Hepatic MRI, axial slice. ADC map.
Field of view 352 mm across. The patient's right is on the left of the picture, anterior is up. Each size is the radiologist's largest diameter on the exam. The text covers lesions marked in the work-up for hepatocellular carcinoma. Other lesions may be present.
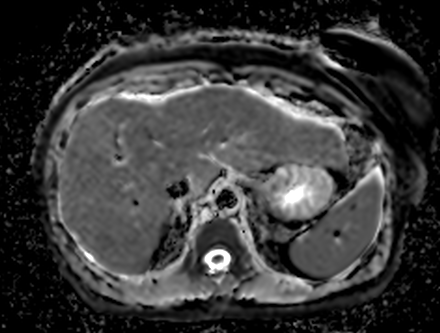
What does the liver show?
This image shows a 30 mm segment VII lesion. It can be seen on the ADC map. This slice passes off its center.
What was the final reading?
Reading of the full exam: LR-5, definitely HCC. HCC by imaging criteria.